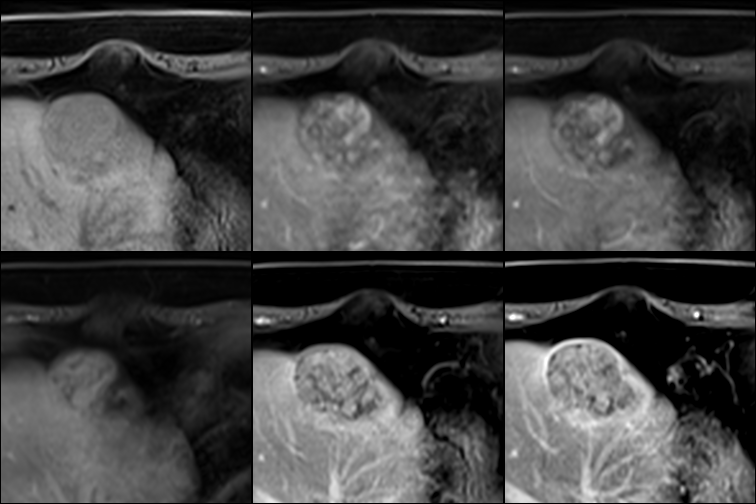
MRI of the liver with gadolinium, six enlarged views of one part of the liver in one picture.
Top row, left to right: pre-contrast T1; first of three arterial acquisitions; arterial phase, second of three in one breath-hold. Bottom row: arterial phase, third of three in one breath-hold; portal venous phase; delayed phase.
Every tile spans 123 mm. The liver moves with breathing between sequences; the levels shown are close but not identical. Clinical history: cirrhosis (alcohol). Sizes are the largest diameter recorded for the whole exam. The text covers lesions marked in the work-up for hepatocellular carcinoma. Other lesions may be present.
- Findings: There is a lesion of 6.2 cm in segments II and III. It has low signal on pre-contrast T1. It is darker than the liver in the arterial phase. It is darker than the liver in the arterial phase. It is darker than the liver in the portal venous phase (washout). It washes out in the delayed phase. An enhancing capsule was recorded for this lesion. Arterial phase hyperenhancement was recorded for this lesion but is not obvious on these views. It is cut away from its widest part on these views.
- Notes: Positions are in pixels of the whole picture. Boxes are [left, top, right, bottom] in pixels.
- Position: On the delayed phase tile, the lesion lies within [548, 347, 644, 417]. Position of the lesion on the portal venous phase tile: [295, 347, 392, 417].
- Impression: Lesion of 6.2 cm in segments II and III. Major features: arterial phase hyperenhancement, washout and an enhancing capsule. Further features on the exam: mosaic architecture and necrosis. LI-RADS LR-5. HCC by imaging criteria.